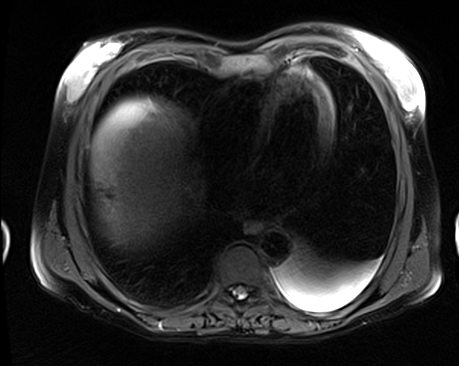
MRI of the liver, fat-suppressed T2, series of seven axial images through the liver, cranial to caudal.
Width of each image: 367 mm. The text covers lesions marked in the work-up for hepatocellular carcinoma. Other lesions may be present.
Image 1
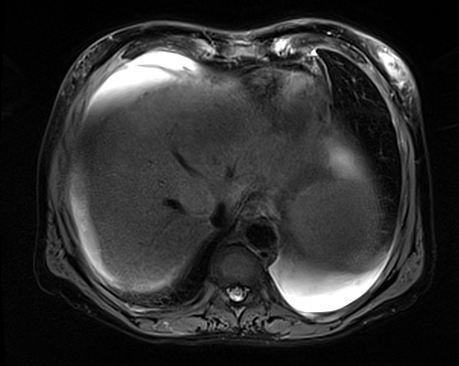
Image 2: A 2.8 cm segment 8 nodule is slightly brighter than the liver on T2.
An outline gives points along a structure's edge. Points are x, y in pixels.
Outline of the 28 mm nodule in segment 8: (191, 185) (201, 185) (209, 190) (212, 196) (212, 210) (209, 216) (193, 216) (184, 207) (181, 199) (182, 194) (184, 190).
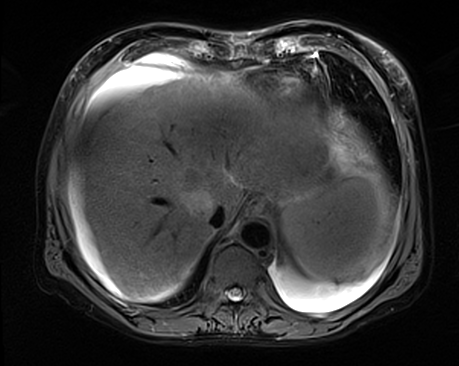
Image 3: The 28 mm nodule in segment 8 is seen again. Outline of the 28 mm nodule in segment 8: (201, 191) (205, 191) (210, 196) (210, 200) (212, 202) (212, 213) (207, 221) (195, 218) (181, 204) (181, 195) (183, 193) (197, 194). A 2.4 cm segment 8 nodule is hypointense on T2. Outline of the 24 mm nodule in segment 8: (187, 169) (194, 169) (201, 175) (203, 182) (199, 186) (192, 189) (187, 189) (185, 185) (185, 172).
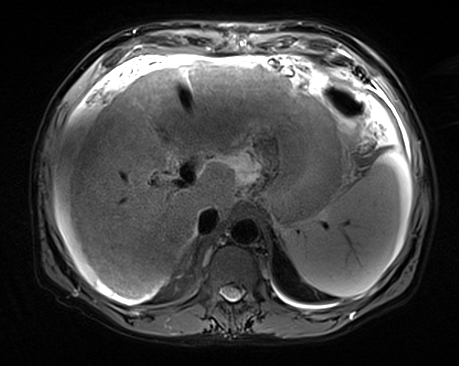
Image 4
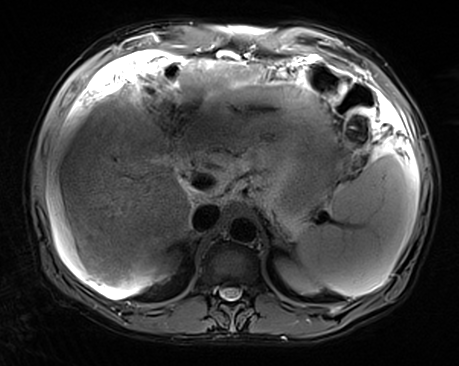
Image 5
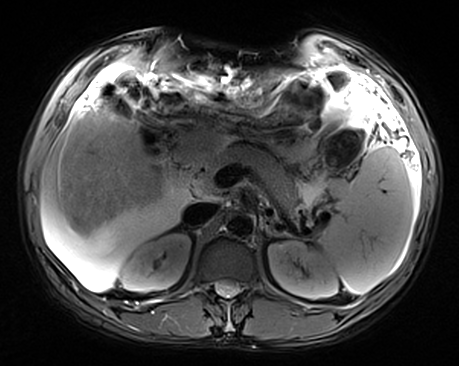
Image 6
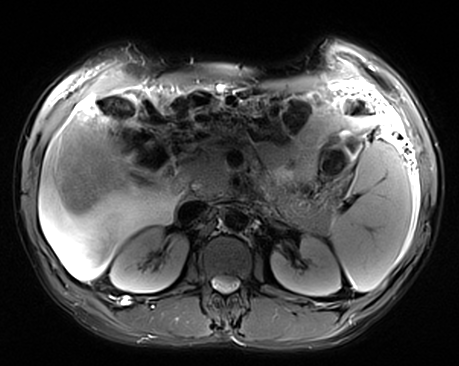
Image 7
{"findings": "The 1.8 cm segment 5 nodule is not visible on T2. The 1.6 cm segment 8 nodule has no correlate on T2.", "impression": "Marked on the whole exam (four): 1.8 cm segment 5 nodule, LR-5, HCC by imaging; 1.6 cm segment 8 nodule, LR-5, HCC by imaging; nodule of 2.4 cm in segment 8, LR-5, biopsy-proven HCC; nodule of 2.8 cm in segment 8, LR-5, biopsy-proven HCC. Multiple tumors, beyond early stage by the Barcelona criteria. The liver is cirrhotic. Background liver as recorded for the exam: moderate cirrhotic distortion, a nodular contour and varices as a sign of portal hypertension."}